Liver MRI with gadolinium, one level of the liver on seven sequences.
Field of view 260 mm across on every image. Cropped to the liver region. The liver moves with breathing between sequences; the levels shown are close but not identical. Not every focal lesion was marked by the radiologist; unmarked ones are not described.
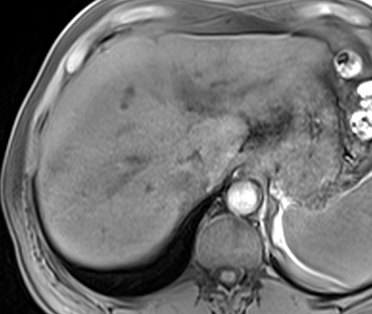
Image 1 of 7: Unenhanced T1 fat-sat. An observation of 32 mm in segment 7 is hypointense on pre-contrast T1.
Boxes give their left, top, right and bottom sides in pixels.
Bounding box of the observation: left=168, top=164, right=211, bottom=203.
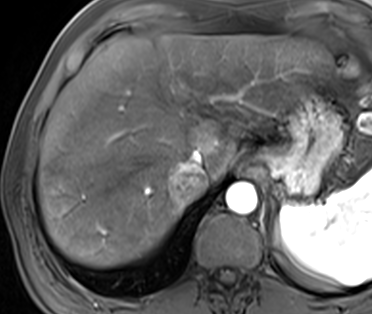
Image 2 of 7: T1 fat-sat after contrast, arterial phase. The observation shows arterial phase hyperenhancement. Bounding box of the observation: left=168, top=160, right=208, bottom=203.
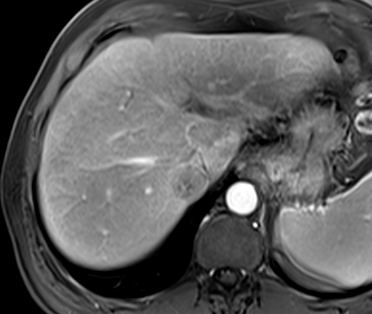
Image 3 of 7: Fat-suppressed T1, portal venous phase. The observation washes out in the portal venous phase. Bounding box of the observation: left=168, top=163, right=208, bottom=199.
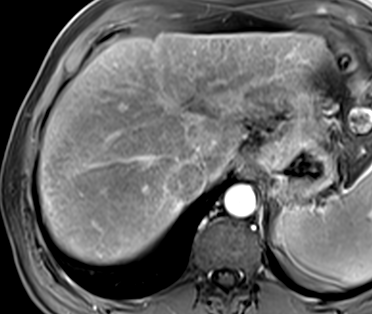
Image 4 of 7: T1 fat-sat after contrast, delayed phase. The observation shows subtle washout in the delayed phase and is bordered by an enhancing capsule. Bounding box of the observation: left=165, top=163, right=207, bottom=200.
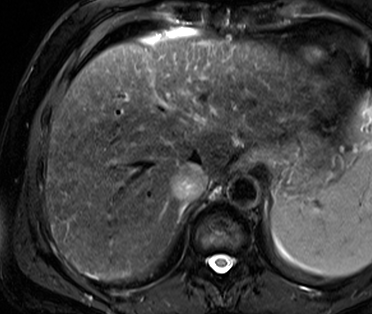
Image 5 of 7: Fat-suppressed T2. The observation has high signal on T2. Position of the observation: left=170, top=163, right=209, bottom=201.
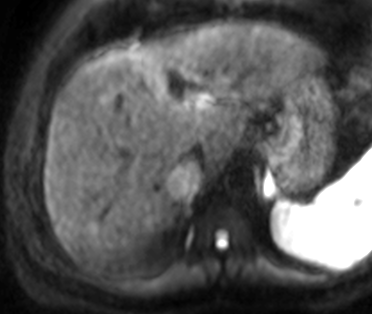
Image 6 of 7: DWI at high b-value (b = 600). The observation is brighter than the liver on high b-value diffusion. The observation lies within left=168, top=161, right=203, bottom=201.
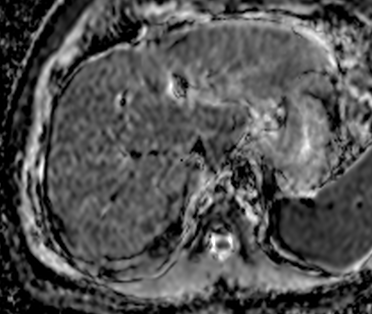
Image 7 of 7: Apparent diffusion coefficient map. The observation can be seen on the ADC map. The observation lies within left=170, top=154, right=201, bottom=192.
Summary: 32 mm observation in segment 7. Major LI-RADS features recorded: arterial phase hyperenhancement, washout and an enhancing capsule. LI-RADS LR-5. Tissue diagnosis: moderately differentiated HCC.